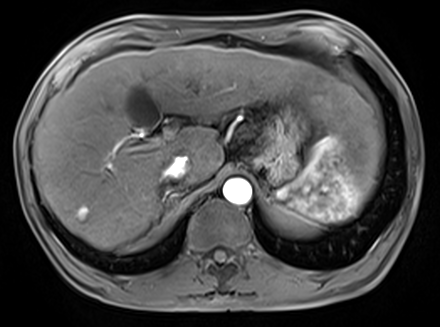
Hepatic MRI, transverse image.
Arterial phase T1 with fat suppression.
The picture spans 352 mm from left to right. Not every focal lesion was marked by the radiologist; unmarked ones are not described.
Reading: Nodule of 15 mm in segment VII. It enhances more than the liver in the arterial phase.
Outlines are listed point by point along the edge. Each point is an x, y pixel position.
Outline of the nodule: 81,206 86,206 89,210 86,214 85,220 79,220 77,218 77,212.
Impression: Reading of the full exam: LI-RADS LR-5. HCC by imaging criteria.